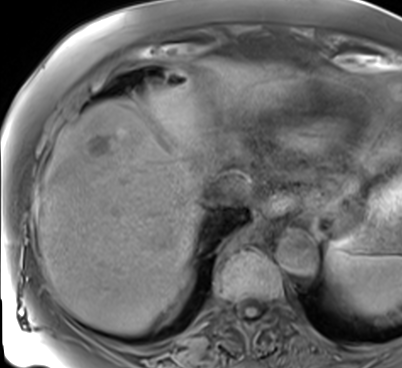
Hepatic MRI with extracellular contrast, seven matched axial images.
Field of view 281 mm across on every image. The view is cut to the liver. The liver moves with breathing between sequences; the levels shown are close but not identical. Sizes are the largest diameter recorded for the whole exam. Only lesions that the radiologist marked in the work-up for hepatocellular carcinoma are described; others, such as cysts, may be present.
1. Fat-suppressed T1 before contrast. A 5.7 cm segment 8 lesion is about isointense to the liver on pre-contrast T1.
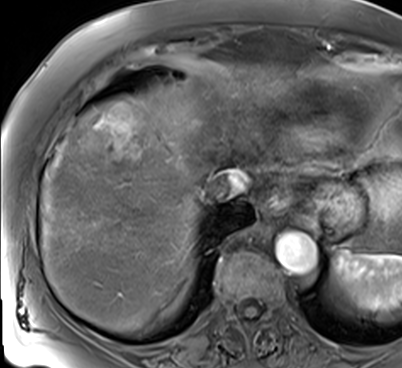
2. Arterial phase T1 with fat suppression. The lesion shows arterial phase hyperenhancement.
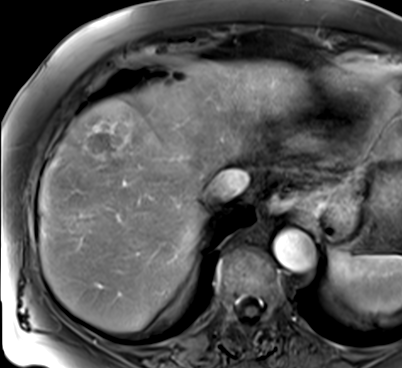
3. Fat-suppressed T1, portal venous phase. The lesion has nearly the same signal as the liver in the portal venous phase.
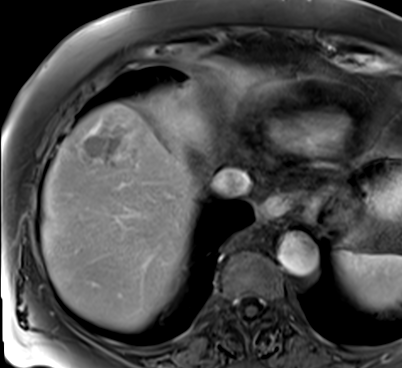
4. Fat-suppressed T1, delayed phase. The lesion is darker than the liver in the delayed phase (washout) and is bordered by an enhancing capsule.
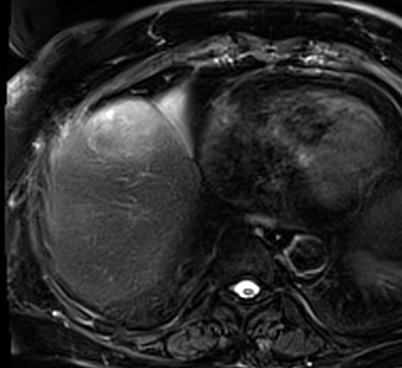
5. Fat-suppressed T2. The lesion is hyperintense on T2.
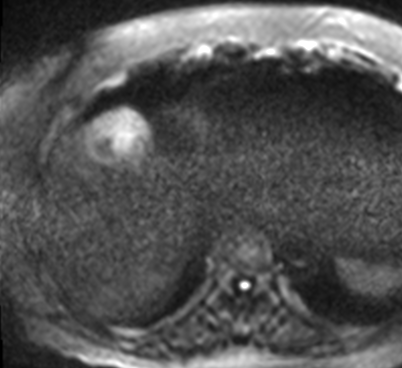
6. Diffusion-weighted, high b-value (b = 800). The lesion has high signal on high b-value diffusion.
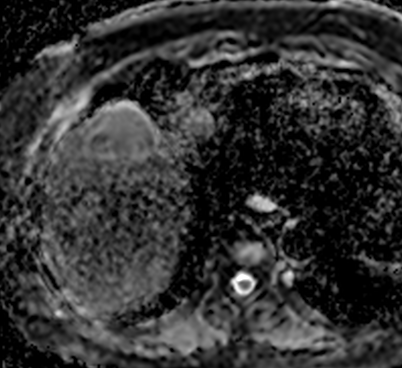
7. Apparent diffusion coefficient map. The lesion is bright on the ADC map.
IMPRESSION: Lesion of 5.7 cm in segment 8. Major features: arterial phase hyperenhancement, washout and an enhancing capsule. Also recorded: mosaic architecture and fat in the lesion. LR-5 (definitely HCC). HCC by imaging criteria.